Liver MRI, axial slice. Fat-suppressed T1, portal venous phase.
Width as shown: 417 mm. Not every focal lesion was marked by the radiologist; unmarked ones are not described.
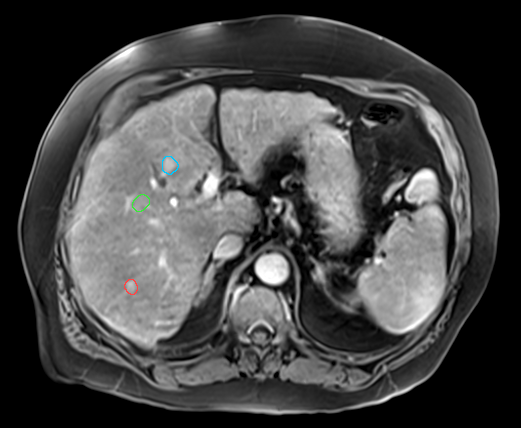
FINDINGS: This image shows a nodule of 11 mm in segment 7. It remains hyperintense to the liver in the portal venous phase without washout and shows no capsule. Nodule of 14 mm in segment 5. It has nearly the same signal as the liver in the portal venous phase. The radiologist also recorded an enhancing capsule in the portal venous phase. Washout in the portal venous phase was recorded for this lesion and is subtle at most on this image. 15 mm segment 4 nodule. It stays brighter than the liver in the portal venous phase (no washout) and shows no capsule. This slice passes off its center.
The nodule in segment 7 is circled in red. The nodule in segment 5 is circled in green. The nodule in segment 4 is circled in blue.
Impression: Whole exam. The nodule in segment 7: LR-3, presumed dysplastic nodule. The nodule in segment 5: LR-5, HCC by imaging. The nodule in segment 4: LR-4, presumed dysplastic nodule.